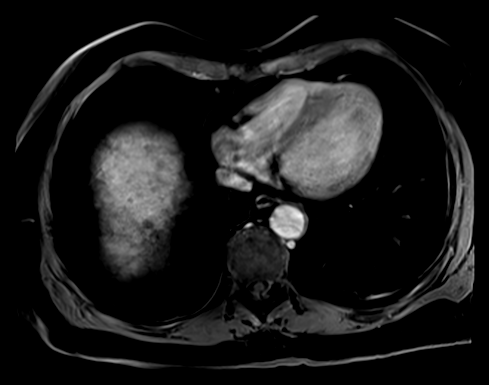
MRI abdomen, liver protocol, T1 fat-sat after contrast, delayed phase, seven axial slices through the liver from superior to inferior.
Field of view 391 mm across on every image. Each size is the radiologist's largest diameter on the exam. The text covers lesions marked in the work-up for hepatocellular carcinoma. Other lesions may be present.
Image 1 of 7
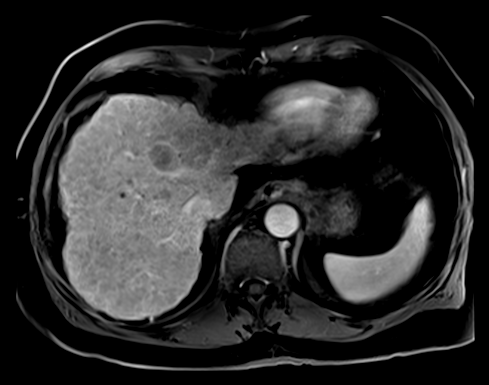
Image 2 of 7: A 31 mm lesion in segment 4 is darker than the liver in the delayed phase (washout) and has an enhancing capsule.
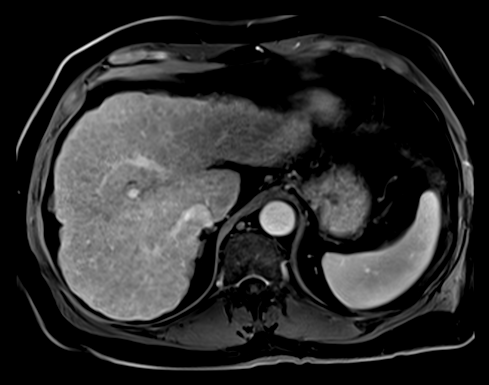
Image 3 of 7
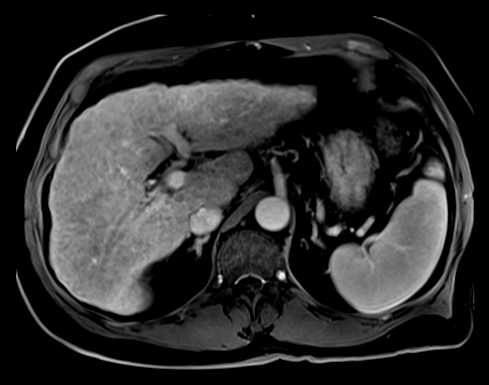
Image 4 of 7
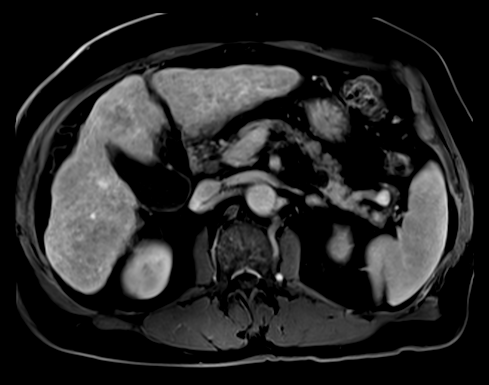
Image 5 of 7: A 45 mm segment 4 lesion is partly darker than the liver in the delayed phase (subtle washout).
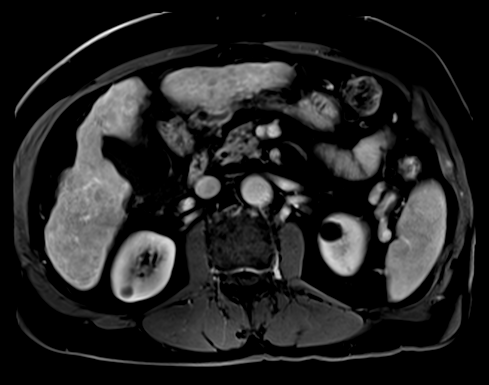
Image 6 of 7
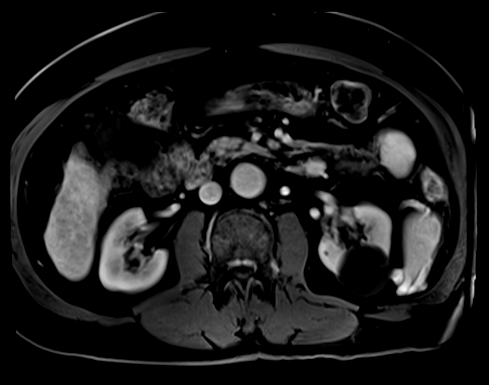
Image 7 of 7
The 10 mm lesion in segment 2 cannot be told from the liver in the delayed phase. Three lesions marked on this exam: 31 mm lesion in segment 4, LR-5, HCC by imaging; lesion of 45 mm in segment 4, LR-5, HCC by imaging; lesion of 10 mm in segment 2, LR-3, presumed dysplastic nodule. Multiple tumors, beyond early stage by the Barcelona criteria. The liver is cirrhotic. The radiologist recorded moderate cirrhotic distortion, a nodular contour and varices as a sign of portal hypertension.